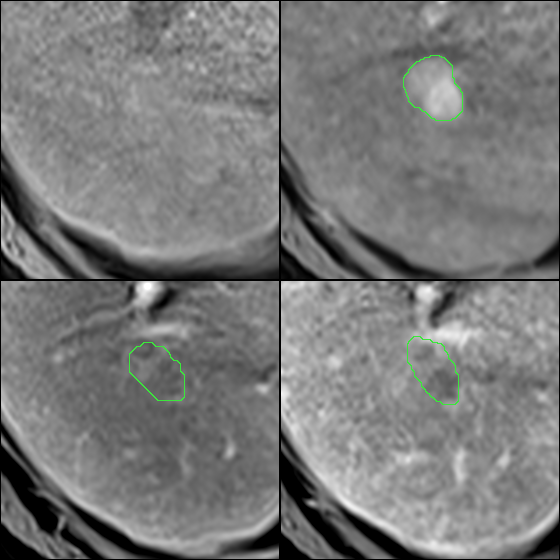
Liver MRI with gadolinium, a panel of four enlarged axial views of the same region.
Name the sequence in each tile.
Top row, left to right: pre-contrast T1; arterial phase. Bottom row: portal venous phase; delayed phase.
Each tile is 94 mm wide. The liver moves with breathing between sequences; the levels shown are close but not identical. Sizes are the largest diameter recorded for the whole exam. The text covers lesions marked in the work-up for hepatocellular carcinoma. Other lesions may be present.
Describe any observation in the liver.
There is a 29 mm segment VII nodule. It is hyperenhancing in the arterial phase. It is partly darker than the liver in the portal venous phase (subtle washout). It shows washout in the delayed phase and has an enhancing capsule. It cannot be told from the liver on pre-contrast T1.
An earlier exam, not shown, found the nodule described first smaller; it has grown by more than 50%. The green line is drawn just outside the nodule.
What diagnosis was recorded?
Nodule of 29 mm in segment VII. Major features: arterial phase hyperenhancement, washout, an enhancing capsule and threshold growth. LR-5 (definitely HCC). HCC by imaging criteria.